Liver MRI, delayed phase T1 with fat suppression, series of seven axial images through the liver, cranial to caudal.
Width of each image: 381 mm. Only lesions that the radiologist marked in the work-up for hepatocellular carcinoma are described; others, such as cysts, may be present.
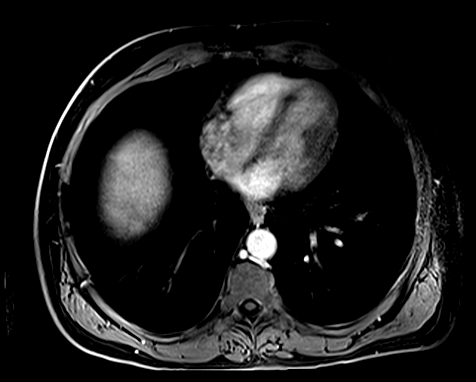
1.
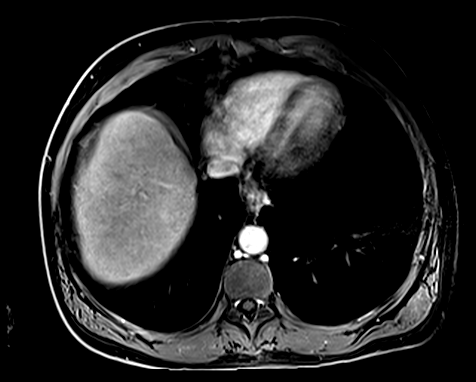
2.
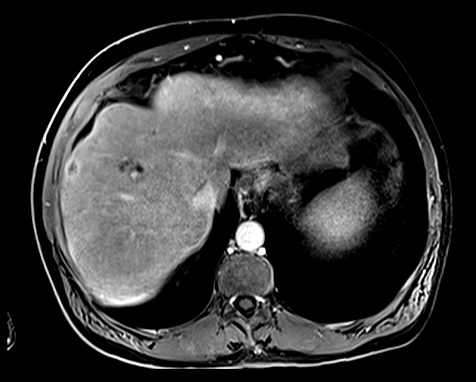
3. A 15 mm lesion in segment VIII shows washout in the delayed phase and is bordered by an enhancing capsule.
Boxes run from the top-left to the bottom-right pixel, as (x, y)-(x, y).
Position of the 15 mm lesion in segment VIII: (65, 158)-(79, 178).
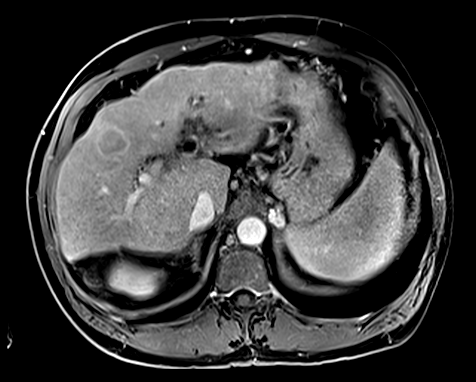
4. A 28 mm segment VIII lesion is about isointense to the liver in the delayed phase and is bordered by an enhancing capsule. Position of the 28 mm lesion in segment VIII: (96, 126)-(128, 157).
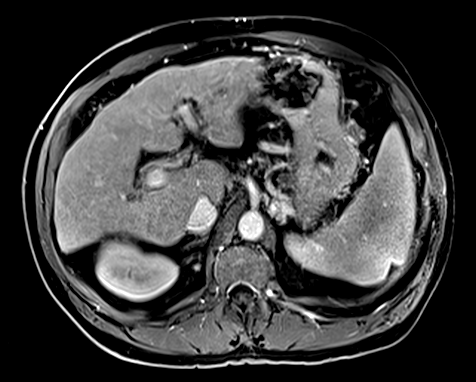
5.
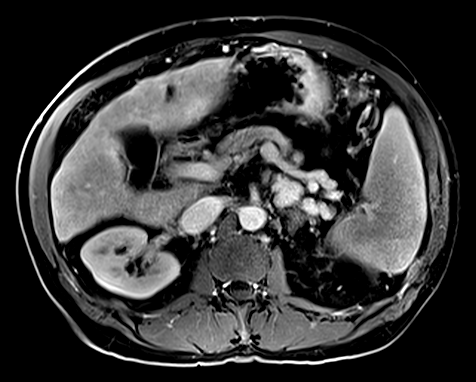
6.
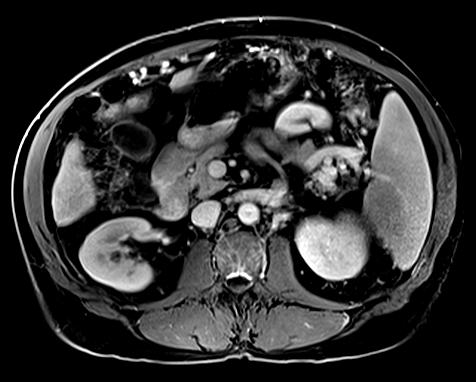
7.
Reading: The 13 mm lesion in segment VII is not visible in the delayed phase.
Summary: Three lesions marked on this exam: 15 mm lesion in segment VIII, LR-5, HCC by imaging; lesion of 28 mm in segment VIII, LR-5, HCC by imaging; lesion of 13 mm in segment VII, LR-2, hemangioma. Multiple tumors, early stage by the Barcelona criteria. Known cirrhosis. Background liver as recorded for the exam: mild cirrhotic distortion and varices as a sign of portal hypertension.